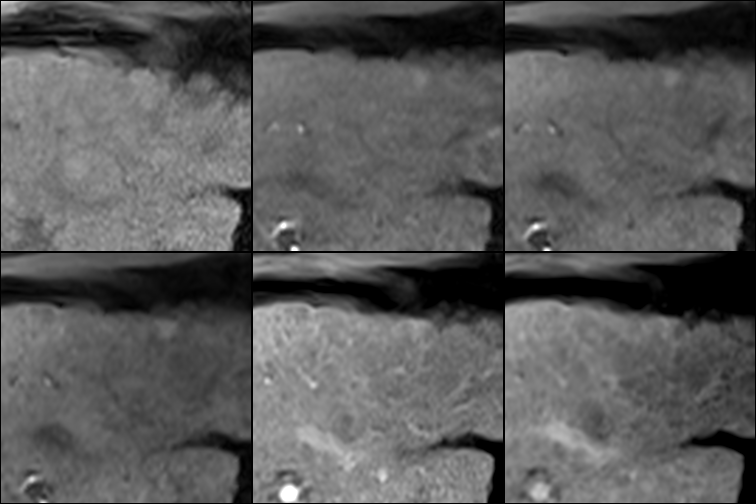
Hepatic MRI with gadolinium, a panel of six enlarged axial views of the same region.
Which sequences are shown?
Tiles from left to right. Upper row: pre-contrast T1; arterial phase, first of three in one breath-hold; second of three arterial acquisitions. Lower row: third of three arterial acquisitions; portal venous phase; delayed phase.
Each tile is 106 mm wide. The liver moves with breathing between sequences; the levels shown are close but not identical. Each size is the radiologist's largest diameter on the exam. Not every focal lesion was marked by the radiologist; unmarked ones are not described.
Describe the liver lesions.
There is an observation of 31 mm in segment 4. It is about isointense to the liver on pre-contrast T1. It is brighter than the liver in the arterial phase. It shows washout in the portal venous phase. It is darker than the liver in the delayed phase (washout). The radiologist also recorded an enhancing capsule. These views pass off its widest part.
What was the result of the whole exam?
Observation of 31 mm in segment 4. Major features: arterial phase hyperenhancement, washout and an enhancing capsule. Further features on the exam: fat in the lesion. LI-RADS category LR-5 (definitely HCC). Diagnosed as hepatocellular carcinoma on imaging. Another marked finding is a 10 mm observation in segment 2 (LR-3, presumed dysplastic nodule).